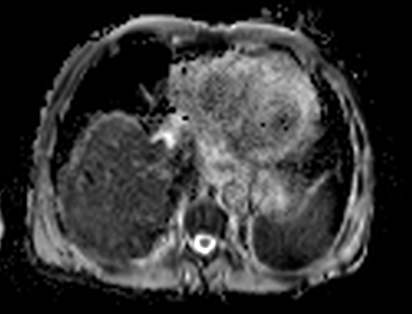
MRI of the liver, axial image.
ADC map.
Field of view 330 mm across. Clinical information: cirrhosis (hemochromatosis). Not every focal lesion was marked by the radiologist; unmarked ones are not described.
1.2 cm segment VII lesion. It can be seen on the ADC map. This slice passes off its center.
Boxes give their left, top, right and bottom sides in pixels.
Bounding box of the lesion: left=80, top=173, right=92, bottom=188. Reading of the full exam: LI-RADS LR-4. The radiologist's working diagnosis was a dysplastic nodule.